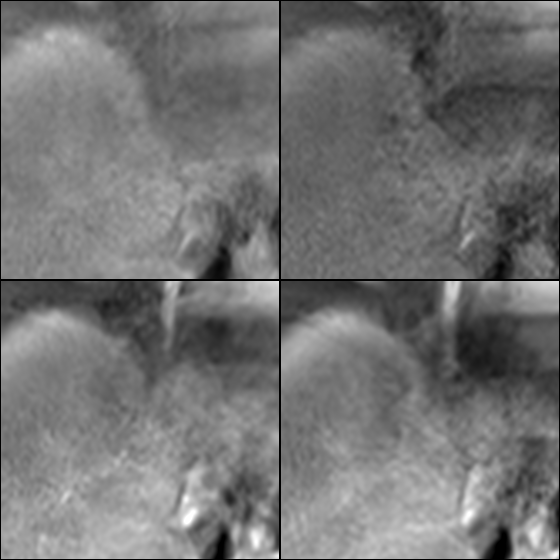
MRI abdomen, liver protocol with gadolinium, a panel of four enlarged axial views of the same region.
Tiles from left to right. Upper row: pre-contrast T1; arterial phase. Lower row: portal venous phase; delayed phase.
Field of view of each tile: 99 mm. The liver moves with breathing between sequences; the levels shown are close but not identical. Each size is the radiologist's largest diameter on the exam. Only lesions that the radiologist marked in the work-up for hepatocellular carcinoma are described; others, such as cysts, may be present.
IMPRESSION: No hepatocellular carcinoma was diagnosed in this patient. Background: cirrhosis.